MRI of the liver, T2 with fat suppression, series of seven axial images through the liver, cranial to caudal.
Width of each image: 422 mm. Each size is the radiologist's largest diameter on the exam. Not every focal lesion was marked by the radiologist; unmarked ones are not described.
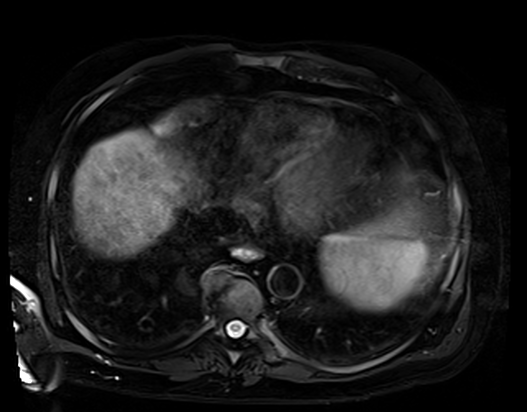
Image 1 of 7
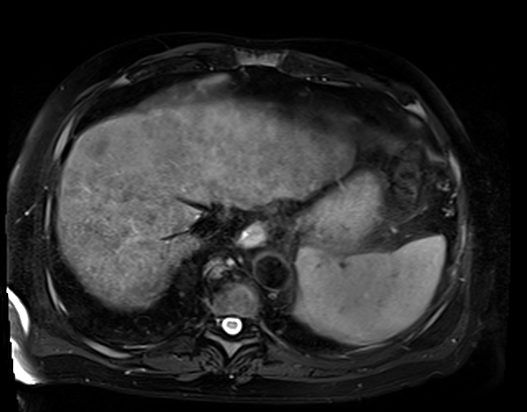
Image 2 of 7
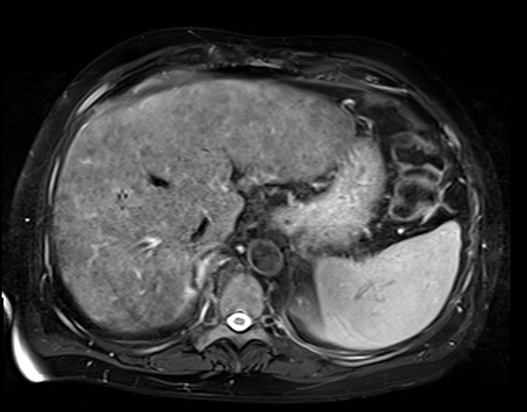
Image 3 of 7
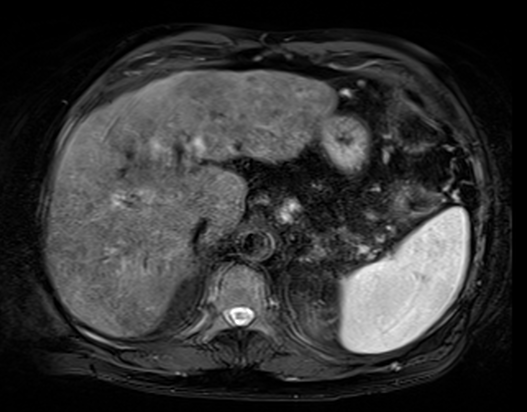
Image 4 of 7
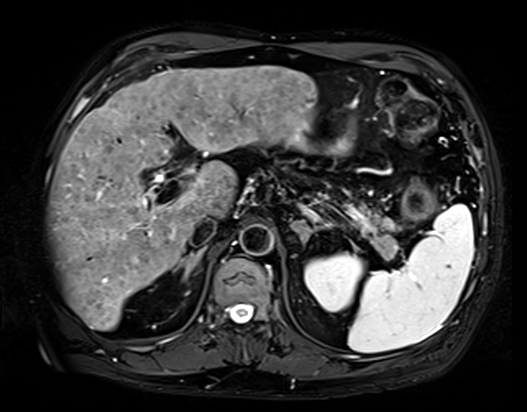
Image 5 of 7
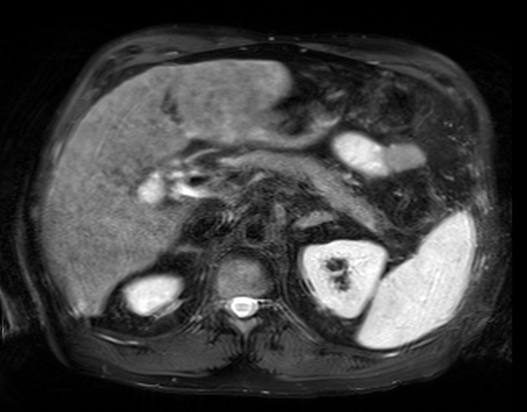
Image 6 of 7
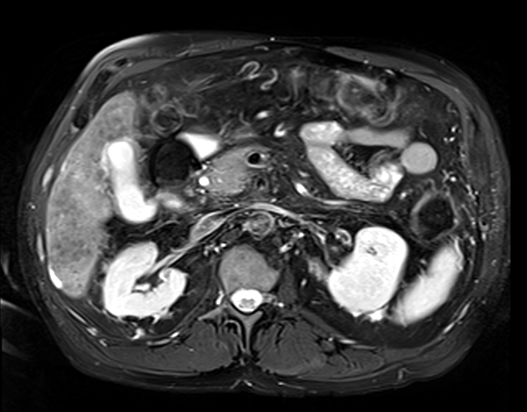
Image 7 of 7
Summary: No HCC was found on this exam. Background: cirrhosis.